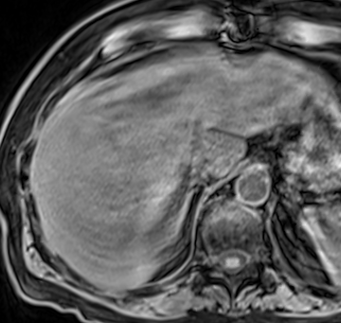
MRI of the liver with an extracellular gadolinium agent, six matched axial images.
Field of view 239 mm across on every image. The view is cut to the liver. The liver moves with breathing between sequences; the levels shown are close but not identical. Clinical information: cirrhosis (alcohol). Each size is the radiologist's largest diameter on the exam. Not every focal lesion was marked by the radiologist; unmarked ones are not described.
(1/6) Fat-suppressed T1 before contrast. An observation in segments II and IV is about isointense to the liver on pre-contrast T1.
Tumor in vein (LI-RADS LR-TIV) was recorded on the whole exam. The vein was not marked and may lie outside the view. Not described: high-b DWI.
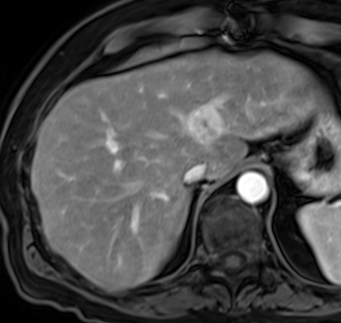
(2/6) T1 fat-sat after contrast, arterial phase. The observation enhances more than the liver in the arterial phase.
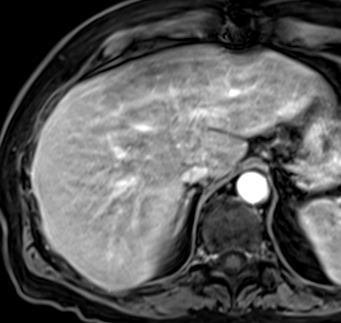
(3/6) T1 fat-sat after contrast, portal venous phase. The observation has nearly the same signal as the liver in the portal venous phase.
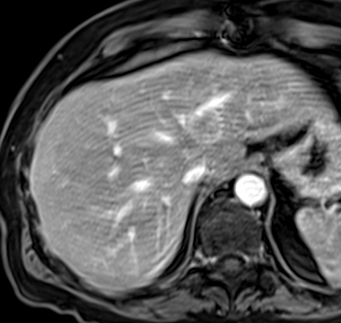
(4/6) T1 fat-sat after contrast, delayed phase. The observation has nearly the same signal as the liver in the delayed phase.
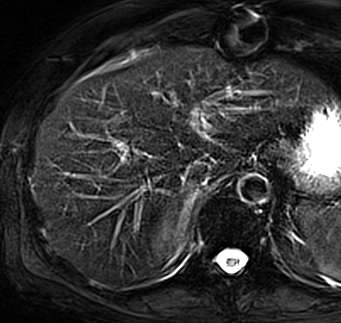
(5/6) T2 with fat suppression. The observation is mildly hyperintense on T2.
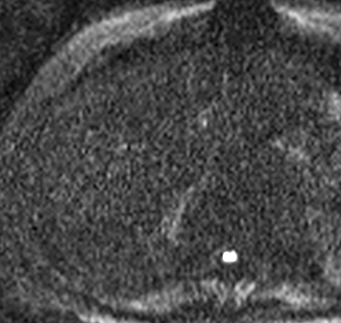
(6/6) DWI at high b-value (b = 800).
The radiologist also recorded an enhancing capsule. Washout was recorded for this lesion and is subtle at most on these images. Biopsy: well differentiated hepatocellular carcinoma.